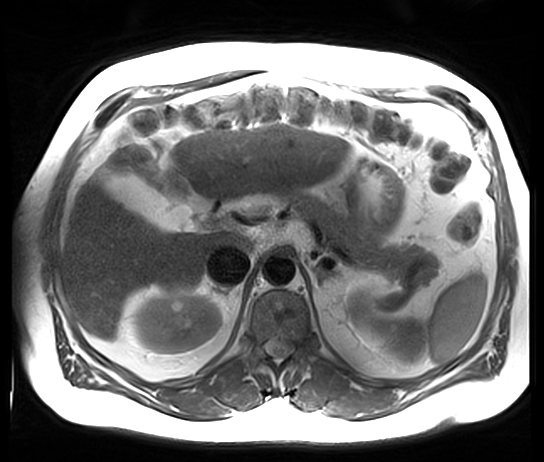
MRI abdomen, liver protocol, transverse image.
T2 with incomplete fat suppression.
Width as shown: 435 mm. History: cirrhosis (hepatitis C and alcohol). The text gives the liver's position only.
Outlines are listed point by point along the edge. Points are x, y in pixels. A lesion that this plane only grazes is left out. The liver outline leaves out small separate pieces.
Liver outline: 91,179 104,195 112,199 123,209 128,212 132,212 142,219 160,235 185,234 187,232 241,232 246,236 246,246 244,249 239,248 236,245 222,245 210,248 202,258 202,270 199,276 199,285 197,288 187,288 179,293 170,293 158,290 152,285 134,287 125,300 122,313 110,337 98,337 81,322 74,310 71,298 67,292 67,281 64,274 64,268 62,266 62,253 66,245 67,228 69,226 72,208 77,198 84,191 87,183. Another part of it: 271,120 287,125 314,126 327,135 338,138 345,143 345,160 331,171 328,171 321,179 284,181 272,186 254,186 243,192 221,194 219,196 207,196 192,182 189,176 177,171 168,157 166,150 170,143 204,128 206,130 239,130 241,128 260,125.